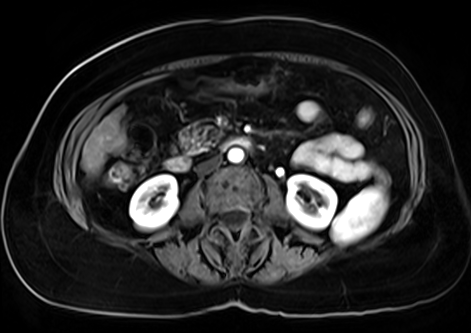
Hepatic MRI, axial image.
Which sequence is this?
T1 fat-sat after contrast, arterial phase.
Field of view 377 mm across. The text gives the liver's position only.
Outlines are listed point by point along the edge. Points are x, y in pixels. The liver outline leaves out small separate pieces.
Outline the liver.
Liver outline: (122, 106) (125, 109) (120, 117) (121, 125) (119, 132) (126, 139) (126, 142) (119, 152) (107, 153) (97, 170) (92, 173) (83, 164) (84, 154) (89, 141) (96, 130).